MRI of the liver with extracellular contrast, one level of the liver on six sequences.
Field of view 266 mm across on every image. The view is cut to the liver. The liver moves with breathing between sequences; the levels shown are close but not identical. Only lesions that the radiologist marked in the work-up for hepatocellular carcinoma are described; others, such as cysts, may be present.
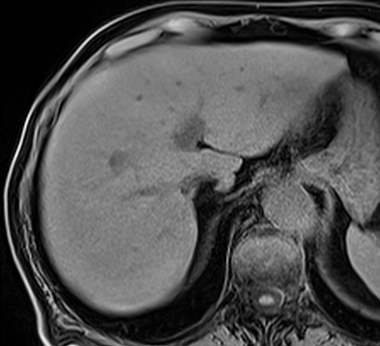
Image 1 of 6: Pre-contrast T1 with fat suppression.
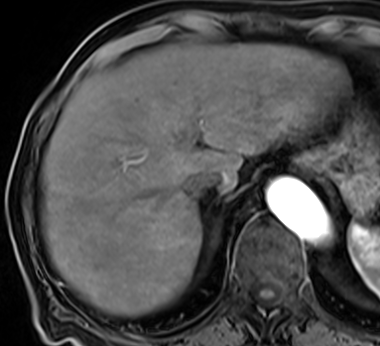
Image 2 of 6: Arterial phase T1 with fat suppression.
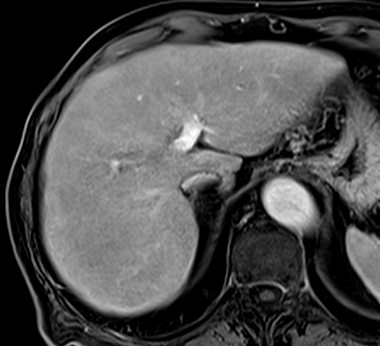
Image 3 of 6: T1 fat-sat after contrast, portal venous phase.
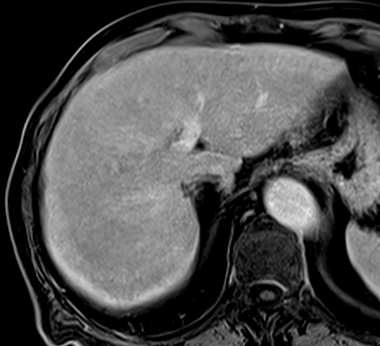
Image 4 of 6: T1 fat-sat after contrast, delayed phase.
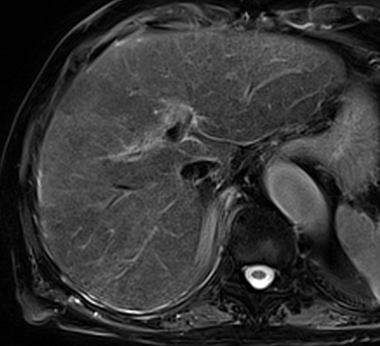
Image 5 of 6: T2 with fat suppression.
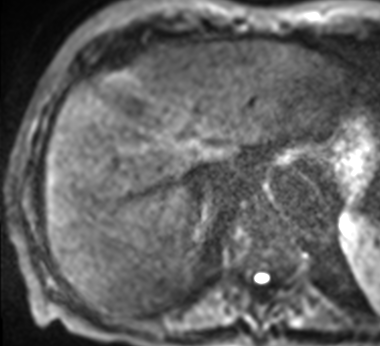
Image 6 of 6: Diffusion-weighted, high b-value (b = 800).
Conclusion: No HCC was found on this exam. Background: cirrhosis.